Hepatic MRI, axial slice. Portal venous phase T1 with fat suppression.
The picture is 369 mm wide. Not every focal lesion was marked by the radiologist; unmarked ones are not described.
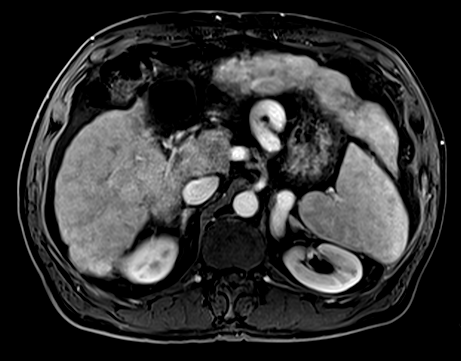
This image shows an observation of 16 mm in segment VII. It stays brighter than the liver in the portal venous phase (no washout) and shows no capsule.